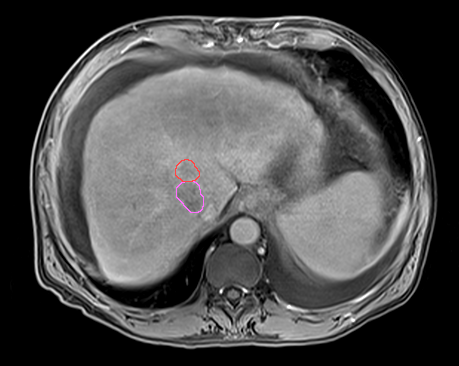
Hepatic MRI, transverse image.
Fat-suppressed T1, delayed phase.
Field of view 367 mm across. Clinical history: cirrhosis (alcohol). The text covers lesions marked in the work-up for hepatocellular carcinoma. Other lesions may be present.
Reading: This image shows a 24 mm nodule in segment 8. It is darker than the liver in the delayed phase (washout). This slice passes off its center. The radiologist also recorded an enhancing capsule in the delayed phase. 28 mm segment 8 nodule. It is darker than the liver in the delayed phase. It is cut away from its widest part here. An enhancing capsule in the delayed phase was recorded for this lesion.
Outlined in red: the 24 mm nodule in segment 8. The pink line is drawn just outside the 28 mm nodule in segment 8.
Summary: Whole exam. The 24 mm nodule in segment 8: LR-5, biopsy-proven HCC. The 28 mm nodule in segment 8: LR-5, biopsy-proven HCC.